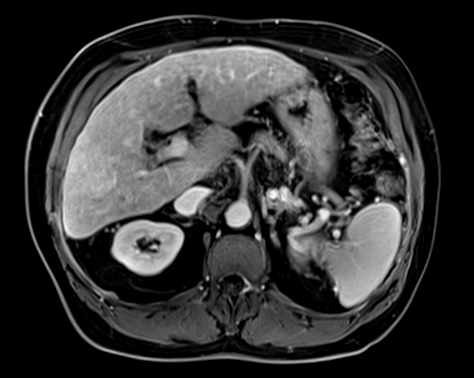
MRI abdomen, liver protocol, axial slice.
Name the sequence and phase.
T1 fat-sat after contrast, delayed phase.
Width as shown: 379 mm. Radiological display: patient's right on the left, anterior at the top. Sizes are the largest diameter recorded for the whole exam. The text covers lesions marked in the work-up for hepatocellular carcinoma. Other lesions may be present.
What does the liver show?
Mass of 63 mm in segments V, VI, VII and VIII. It stays brighter than the liver in the delayed phase (no washout) and has no enhancing capsule.
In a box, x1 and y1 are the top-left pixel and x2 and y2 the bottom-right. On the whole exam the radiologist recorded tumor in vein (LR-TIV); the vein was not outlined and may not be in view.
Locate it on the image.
Bounding box of the mass: x1=65 y1=134 x2=114 y2=199.
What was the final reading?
Tissue diagnosis: HCC.